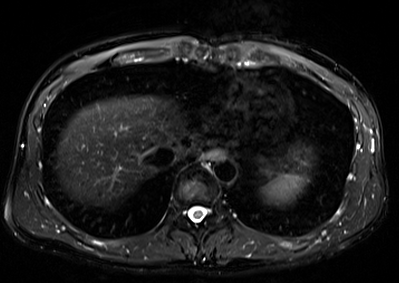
Liver MRI, T2 with fat suppression, series of seven axial images through the liver, cranial to caudal.
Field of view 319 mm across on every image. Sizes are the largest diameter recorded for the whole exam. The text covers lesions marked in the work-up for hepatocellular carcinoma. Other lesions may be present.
(1/7)
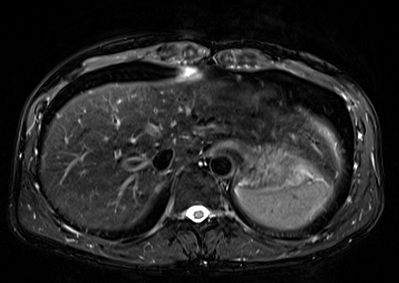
(2/7)
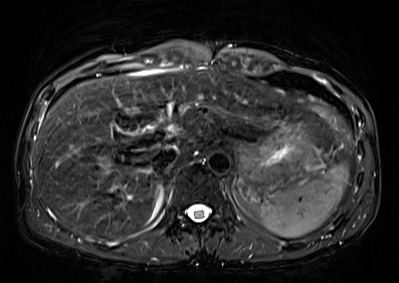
(3/7)
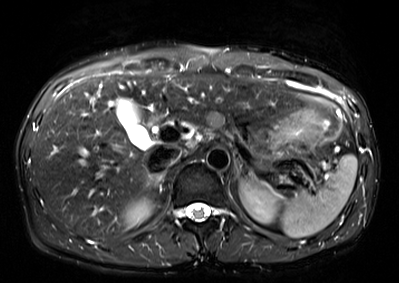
(4/7) A 1.8 cm segment III nodule has high signal on T2.
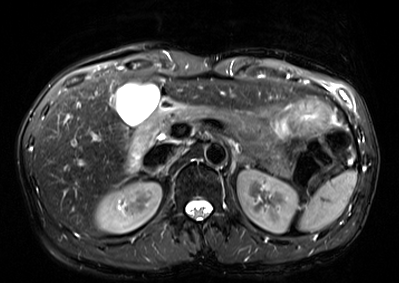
(5/7)
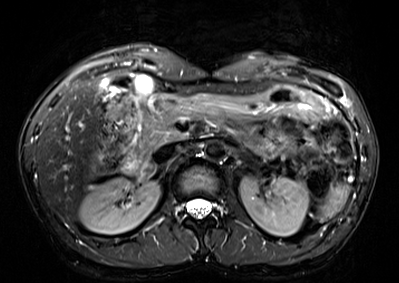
(6/7)
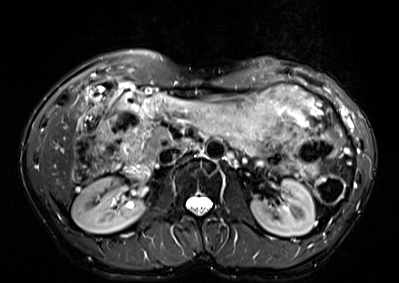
(7/7)
Impression: Marked on the whole exam (one): 1.8 cm nodule in segment III, LR-5, biopsy-proven HCC. Recorded pattern: single tumor; Barcelona criteria: very early stage. The liver is cirrhotic. The radiologist recorded mild cirrhotic distortion.